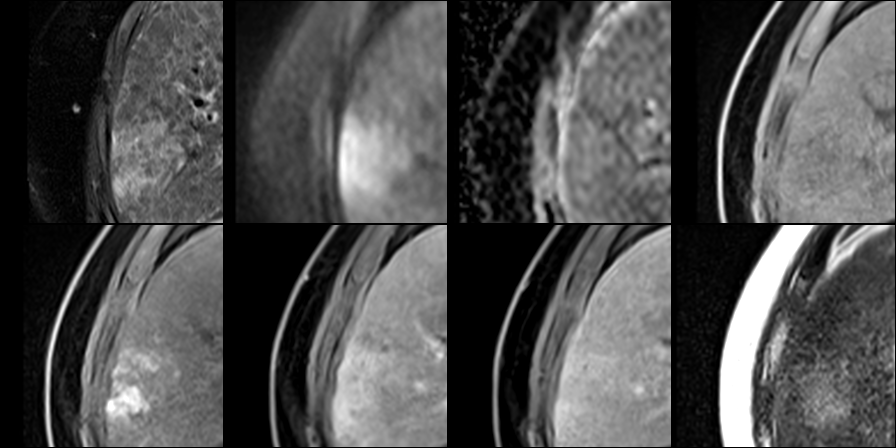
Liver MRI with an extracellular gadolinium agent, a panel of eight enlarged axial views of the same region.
Top row, left to right: fat-suppressed T2; high-b DWI; ADC map; pre-contrast T1. Bottom row: arterial phase; portal venous phase; delayed phase; T2 HASTE.
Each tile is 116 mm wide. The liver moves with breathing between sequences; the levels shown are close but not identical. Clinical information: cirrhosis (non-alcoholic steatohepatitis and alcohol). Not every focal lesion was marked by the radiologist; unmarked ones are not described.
Reading: A 63 mm lesion in segments V, VI, VII and VIII is seen. It is hyperintense on T2. It has high signal on high b-value diffusion. It is visible on the ADC map. It is hyperenhancing in the arterial phase. It stays brighter than the liver in the portal venous phase (no washout) and shows no capsule. It does not wash out in the delayed phase. It cannot be told from the liver on pre-contrast T1.
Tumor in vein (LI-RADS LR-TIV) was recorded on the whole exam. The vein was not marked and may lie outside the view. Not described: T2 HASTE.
Summary: Lesion of 63 mm in segments V, VI, VII and VIII. Further features on the exam: mosaic architecture. Tissue diagnosis: HCC.